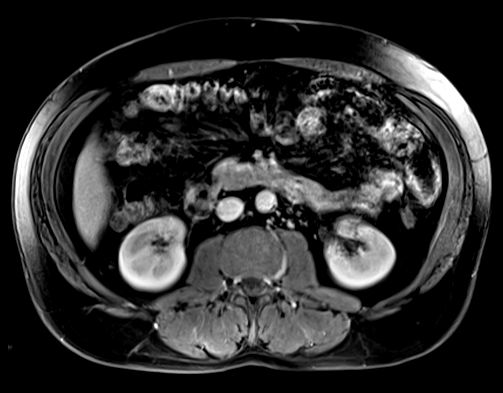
MRI abdomen, liver protocol, axial slice.
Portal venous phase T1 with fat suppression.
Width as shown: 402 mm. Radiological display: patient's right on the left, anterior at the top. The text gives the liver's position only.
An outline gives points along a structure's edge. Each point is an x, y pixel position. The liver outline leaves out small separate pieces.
Liver outline: (90, 146) (104, 204) (102, 223) (97, 229) (95, 243) (92, 242) (83, 231) (77, 210) (79, 164).